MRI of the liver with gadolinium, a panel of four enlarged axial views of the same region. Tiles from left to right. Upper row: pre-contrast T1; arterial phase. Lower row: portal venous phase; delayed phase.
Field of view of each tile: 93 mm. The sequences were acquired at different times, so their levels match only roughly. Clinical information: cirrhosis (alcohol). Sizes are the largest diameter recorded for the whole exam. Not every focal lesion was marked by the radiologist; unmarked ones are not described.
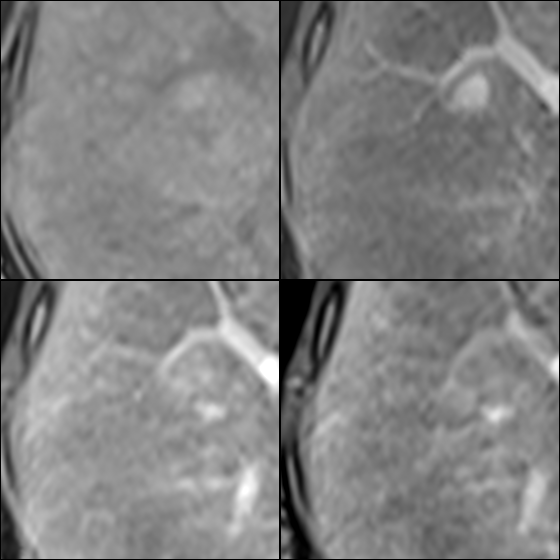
Description: An observation of 14 mm in segment V is seen. It is brighter than the liver on pre-contrast T1. It is hyperenhancing in the arterial phase. It is about isointense to the liver in the portal venous phase. It has nearly the same signal as the liver in the delayed phase and is bordered by an enhancing capsule. The radiologist also recorded washout, which is at most subtle on these views.
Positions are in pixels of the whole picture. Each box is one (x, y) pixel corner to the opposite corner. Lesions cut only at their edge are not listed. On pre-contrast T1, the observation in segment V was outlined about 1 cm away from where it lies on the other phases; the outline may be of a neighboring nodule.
On the portal venous phase tile, the observation lies within (177, 354) to (208, 392).
Summary: 14 mm segment V observation. Major features: arterial phase hyperenhancement, washout and an enhancing capsule. LR-5 (definitely HCC). Diagnosed as hepatocellular carcinoma on imaging.